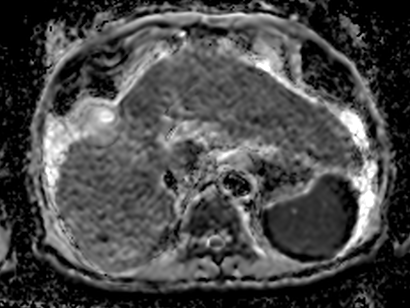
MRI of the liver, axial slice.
Apparent diffusion coefficient map.
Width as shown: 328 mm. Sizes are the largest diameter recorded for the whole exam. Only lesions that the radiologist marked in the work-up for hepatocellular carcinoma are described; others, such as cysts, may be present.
Description: There is a 1.3 cm segment 7 observation. It has a lower ADC than the liver.
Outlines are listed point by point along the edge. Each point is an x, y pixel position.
The outline of the observation runs through (98, 232) (108, 233) (109, 236) (107, 241) (101, 241) (98, 239) (96, 237).